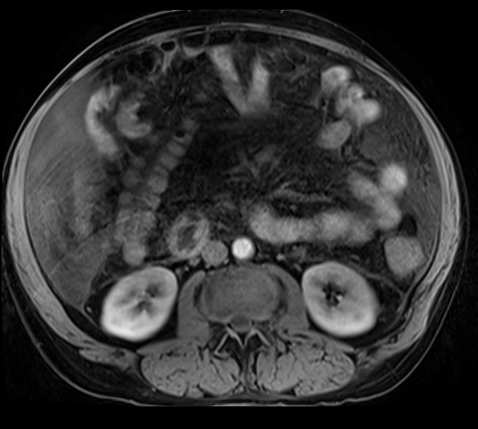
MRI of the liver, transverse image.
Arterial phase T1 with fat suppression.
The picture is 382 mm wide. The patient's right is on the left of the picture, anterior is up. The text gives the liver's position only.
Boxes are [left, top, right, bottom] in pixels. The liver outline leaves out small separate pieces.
The liver lies within [74, 175, 85, 226].